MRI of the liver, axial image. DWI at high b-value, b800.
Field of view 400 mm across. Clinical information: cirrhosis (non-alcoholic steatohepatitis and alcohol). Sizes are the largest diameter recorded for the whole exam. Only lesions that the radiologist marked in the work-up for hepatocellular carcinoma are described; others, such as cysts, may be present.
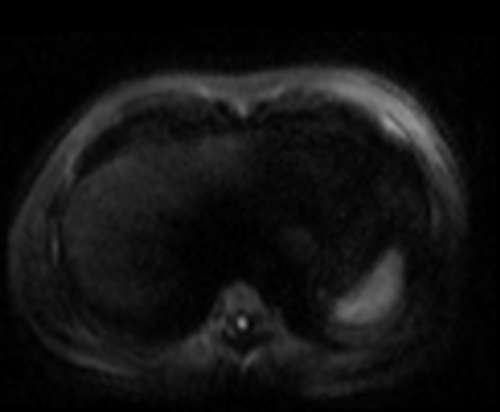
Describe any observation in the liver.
An observation of 28 mm in segment II is seen. It is much brighter than the liver on high b-value diffusion.
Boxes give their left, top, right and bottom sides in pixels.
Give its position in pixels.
Position of the observation: left=287, top=228, right=311, bottom=244.
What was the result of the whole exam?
With all sequences, the radiologist's category is LI-RADS category LR-5 (definitely HCC). HCC by imaging criteria.